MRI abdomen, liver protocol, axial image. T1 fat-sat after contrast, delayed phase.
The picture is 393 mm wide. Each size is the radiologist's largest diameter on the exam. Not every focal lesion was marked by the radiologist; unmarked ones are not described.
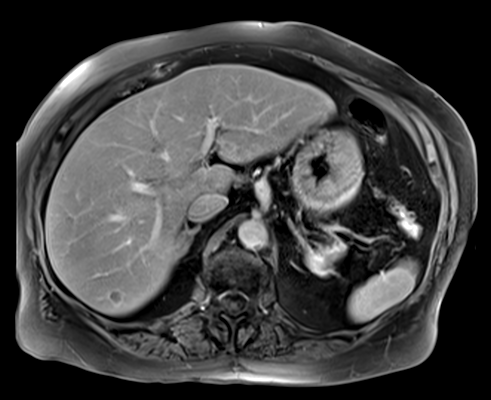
Findings: This image shows a 16 mm segment VII observation. It washes out in the delayed phase and has an enhancing capsule.
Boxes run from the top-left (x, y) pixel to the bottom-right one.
Position of the observation: (108, 289) to (123, 307).
Summary: On the whole exam it was read as LI-RADS category LR-5 (definitely HCC). HCC by imaging criteria.